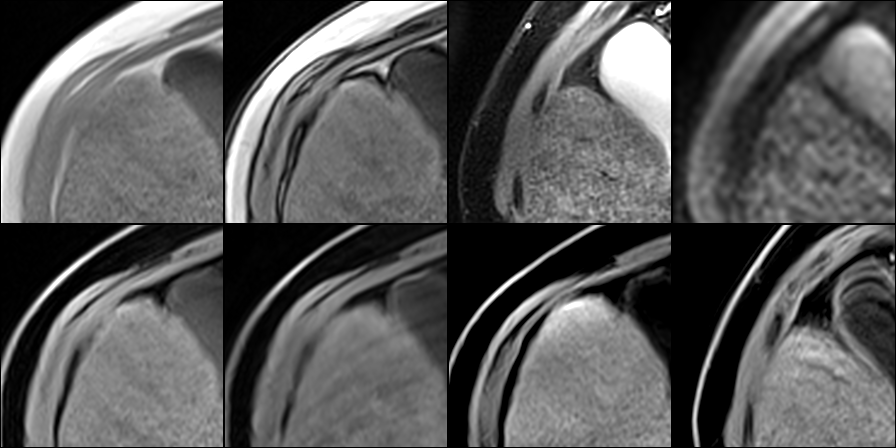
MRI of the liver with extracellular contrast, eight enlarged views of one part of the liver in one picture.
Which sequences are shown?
Top row, left to right: in-phase T1; opposed-phase T1; fat-suppressed T2; high-b DWI. Bottom row: pre-contrast T1; arterial phase; portal venous phase; delayed phase.
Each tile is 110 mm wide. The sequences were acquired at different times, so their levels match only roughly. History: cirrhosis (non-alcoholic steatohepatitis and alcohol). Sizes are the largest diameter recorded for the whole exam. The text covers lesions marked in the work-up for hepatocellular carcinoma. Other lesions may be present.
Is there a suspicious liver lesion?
This patient had no HCC.